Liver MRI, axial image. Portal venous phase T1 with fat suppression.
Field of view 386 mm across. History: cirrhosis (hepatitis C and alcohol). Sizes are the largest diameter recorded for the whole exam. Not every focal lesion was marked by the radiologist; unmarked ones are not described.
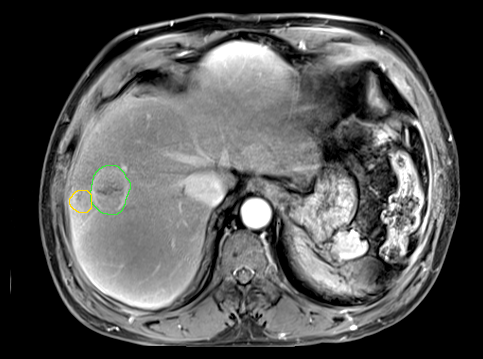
Description: There is a 21 mm observation in segment VIII. It is about isointense to the liver in the portal venous phase and is bordered by an enhancing capsule. It is cut away from its widest part here. Washout in the portal venous phase was recorded for this lesion and is subtle at most on this image. Observation of 37 mm in segment VIII. It shows subtle washout in the portal venous phase and is bordered by an enhancing capsule.
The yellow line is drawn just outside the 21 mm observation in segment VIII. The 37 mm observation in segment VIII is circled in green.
Conclusion: Whole exam. The 21 mm observation in segment VIII: LR-5, HCC by imaging. The 37 mm observation in segment VIII: LR-5, biopsy-proven HCC.